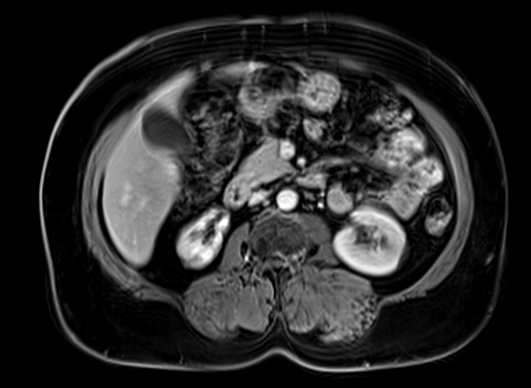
Liver MRI, transverse image.
T1 fat-sat after contrast, delayed phase.
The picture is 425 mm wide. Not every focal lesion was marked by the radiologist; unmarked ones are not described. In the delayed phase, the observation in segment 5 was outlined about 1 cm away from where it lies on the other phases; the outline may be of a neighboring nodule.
- Findings: Segment 5 observation. It is brighter than the liver in the delayed phase.